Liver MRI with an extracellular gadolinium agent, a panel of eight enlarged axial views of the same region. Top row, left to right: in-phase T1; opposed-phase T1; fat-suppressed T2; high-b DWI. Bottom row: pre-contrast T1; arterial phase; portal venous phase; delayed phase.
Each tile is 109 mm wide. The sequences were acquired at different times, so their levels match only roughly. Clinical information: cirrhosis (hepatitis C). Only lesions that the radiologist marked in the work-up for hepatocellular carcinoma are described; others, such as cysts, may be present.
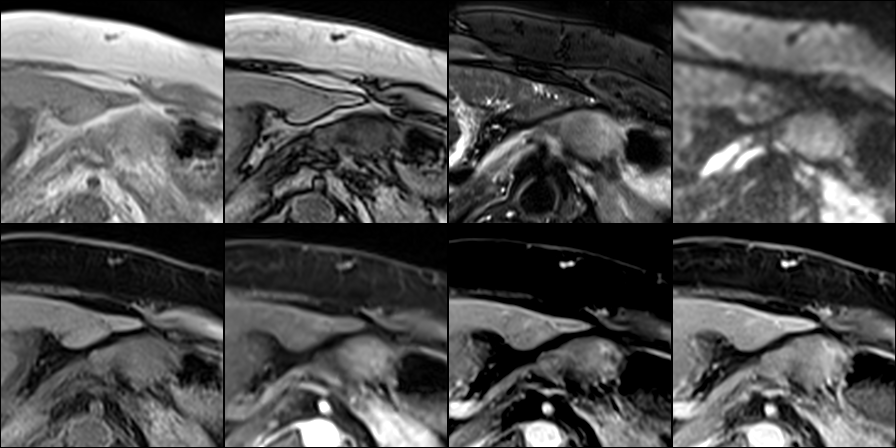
Reading: There is a lesion of 32 mm in the liver. It is visible on T2. It can be seen on high b-value diffusion. It can be seen on pre-contrast T1. It is visible in the arterial phase. It is visible in the portal venous phase. It is visible in the delayed phase. Signal loss on the opposed-phase image points to fat in the lesion.
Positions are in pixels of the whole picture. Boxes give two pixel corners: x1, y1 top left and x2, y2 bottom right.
On the arterial phase tile, the lesion lies within x1=339 y1=338 x2=385 y2=372. Position of the lesion on the delayed phase tile: x1=788 y1=336 x2=841 y2=384.
Summary: 32 mm lesion in the liver. Major LI-RADS features recorded: arterial phase hyperenhancement, washout and an enhancing capsule. Further features on the exam: fat in the lesion and necrosis. LR-5, definitely HCC. Biopsy: moderately differentiated hepatocellular carcinoma.